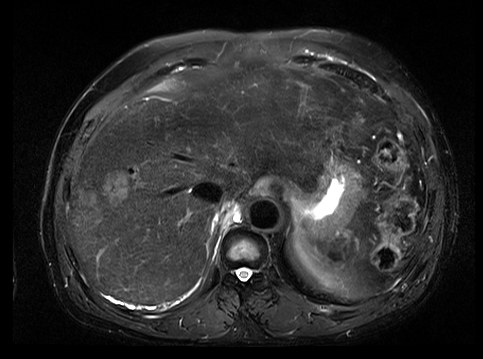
MRI of the liver, transverse image.
T2 with fat suppression.
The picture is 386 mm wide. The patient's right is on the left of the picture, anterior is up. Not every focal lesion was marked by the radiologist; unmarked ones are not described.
Reading: This image shows a lesion of 21 mm in segment 8. It is slightly brighter than the liver on T2. A 37 mm segment 8 lesion is seen. It has high signal on T2.
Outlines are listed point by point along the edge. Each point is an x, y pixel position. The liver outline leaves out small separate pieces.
The outline of the 21 mm lesion in segment 8 runs through 80,191 93,192 97,200 97,205 79,205 74,200 74,196. Outline of the 37 mm lesion in segment 8: 120,169 124,172 128,179 127,196 122,203 112,203 105,198 102,192 102,181 104,175 107,172 114,172.
The liver's border passes through 256,71 265,71 269,74 277,87 282,103 288,113 309,133 315,142 317,147 317,166 315,176 311,180 306,181 292,177 275,168 260,167 248,177 246,185 238,191 225,191 223,186 216,181 205,181 194,184 190,189 190,193 194,197 210,203 213,205 213,208 203,243 201,270 189,286 173,296 153,301 121,297 101,287 93,279 87,269 80,253 78,239 74,228 74,199 78,184 79,171 93,142 109,123 133,105 144,101 165,104 181,104 221,85.